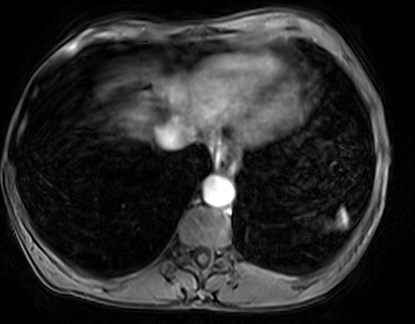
MRI of the liver, axial slice.
Fat-suppressed T1, arterial phase.
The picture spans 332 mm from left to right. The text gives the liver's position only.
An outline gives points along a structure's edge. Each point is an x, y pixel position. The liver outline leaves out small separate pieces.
The outline of the liver runs through 146,69 152,69 166,77 171,86 172,93 169,101 158,114 152,126 147,131 139,132 133,130 129,126 115,105 113,97 121,85 128,79.